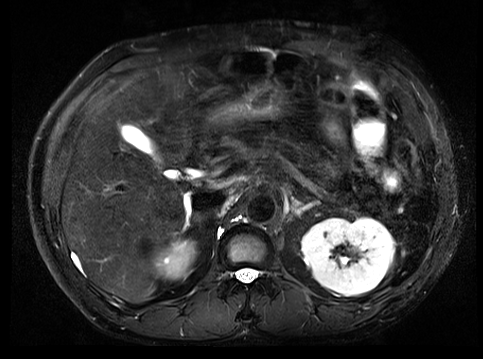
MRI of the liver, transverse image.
T2 with fat suppression.
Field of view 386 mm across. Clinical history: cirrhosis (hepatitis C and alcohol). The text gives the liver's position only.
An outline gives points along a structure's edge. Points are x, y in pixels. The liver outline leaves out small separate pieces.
The liver's border passes through 165,72 178,72 183,79 183,110 186,128 189,135 186,151 177,159 173,159 169,162 160,144 141,126 132,121 117,118 114,120 114,128 119,140 127,147 150,160 165,180 173,187 180,200 180,225 177,232 163,244 152,257 152,277 147,287 143,291 133,294 118,293 102,286 92,279 85,267 82,257 74,248 68,237 68,230 64,223 64,204 66,201 66,190 69,175 71,173 77,148 90,121 138,83.